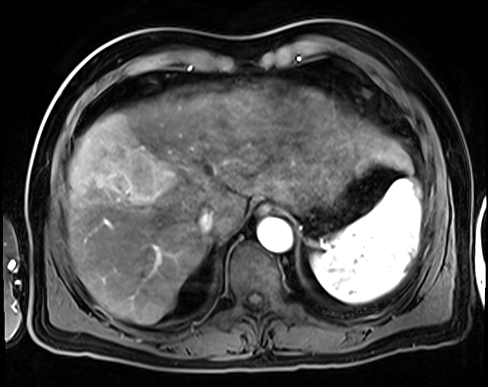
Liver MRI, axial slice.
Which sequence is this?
T1 fat-sat after contrast, arterial phase.
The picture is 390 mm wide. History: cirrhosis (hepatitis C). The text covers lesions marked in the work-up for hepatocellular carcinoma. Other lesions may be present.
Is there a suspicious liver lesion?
There is a 70 mm segment 8 lesion. It is hyperenhancing in the arterial phase.
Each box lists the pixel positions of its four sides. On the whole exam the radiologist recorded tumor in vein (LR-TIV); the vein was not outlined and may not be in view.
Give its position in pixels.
The lesion lies within left=99, top=146, right=175, bottom=204.